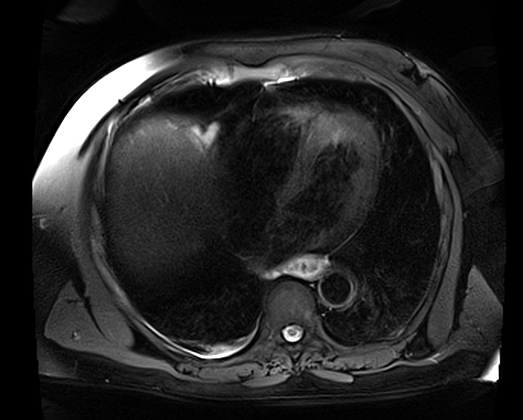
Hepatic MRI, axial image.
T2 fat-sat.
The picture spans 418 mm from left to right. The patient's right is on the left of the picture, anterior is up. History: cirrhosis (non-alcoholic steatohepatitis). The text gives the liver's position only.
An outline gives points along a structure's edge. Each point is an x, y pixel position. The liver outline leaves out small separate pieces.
Liver outline: 154,121 168,121 180,125 185,128 185,130 188,131 205,150 208,157 209,174 211,177 208,223 199,247 192,254 172,263 162,264 154,269 138,269 133,267 124,258 114,237 113,229 111,227 111,183 116,164 116,156 121,143 140,127.